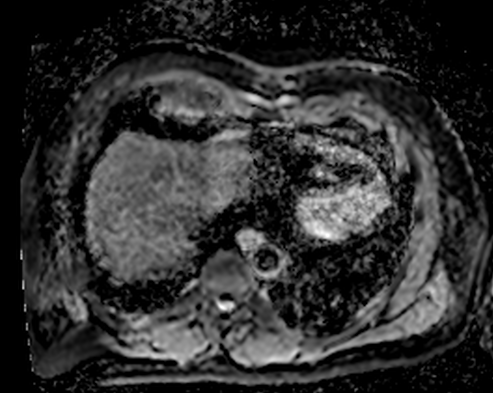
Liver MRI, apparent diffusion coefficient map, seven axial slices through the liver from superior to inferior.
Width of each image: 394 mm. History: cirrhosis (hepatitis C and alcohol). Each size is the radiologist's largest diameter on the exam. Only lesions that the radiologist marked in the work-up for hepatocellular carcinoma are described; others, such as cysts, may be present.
1.
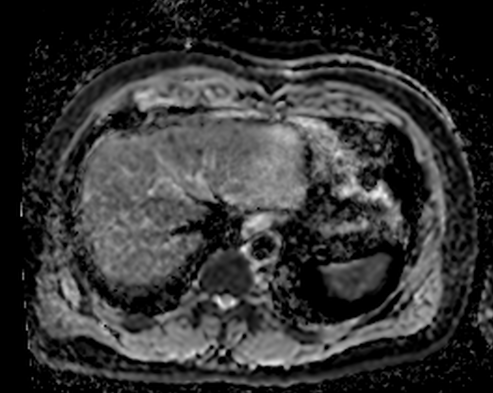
2.
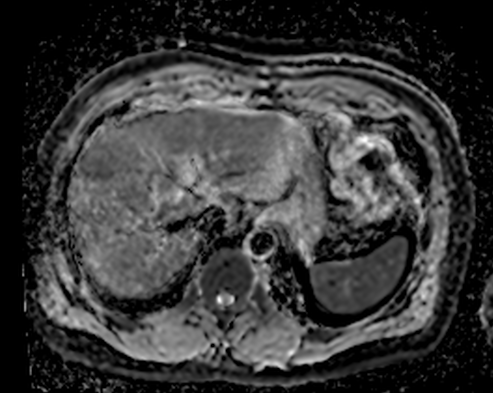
3. An observation of 3.5 cm in segment 8 can be seen on the ADC map.
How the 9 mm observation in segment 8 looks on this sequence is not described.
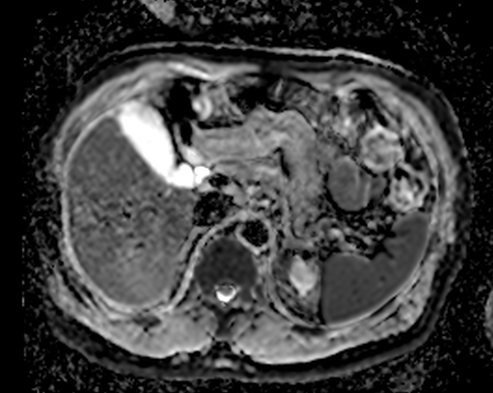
4.
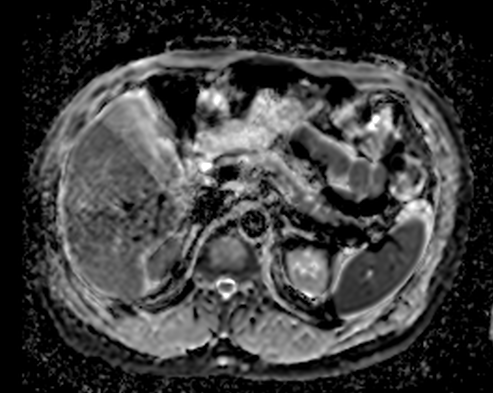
5.
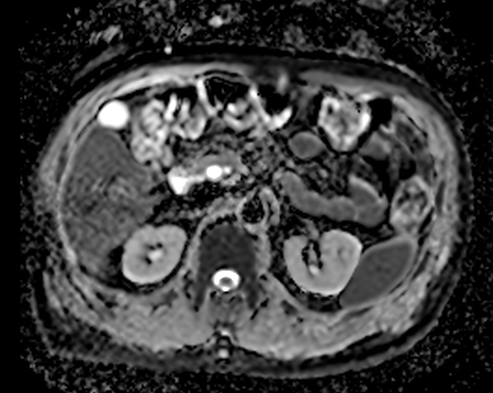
6.
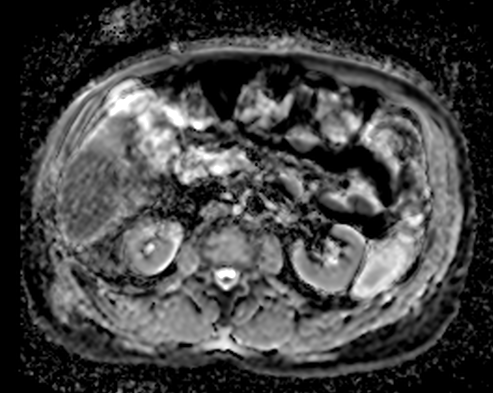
7.
Findings: The 9 mm observation in segment 4 has no correlate on the ADC map.
Conclusion: Marked on the whole exam (three): 9 mm observation in segment 4, LR-4, presumed dysplastic nodule; 3.5 cm segment 8 observation, LR-5, biopsy-proven HCC; 9 mm segment 8 observation, LR-4, presumed dysplastic nodule. Recorded pattern: single tumor; Barcelona criteria: early stage. Background liver as recorded for the exam: moderate cirrhotic distortion.